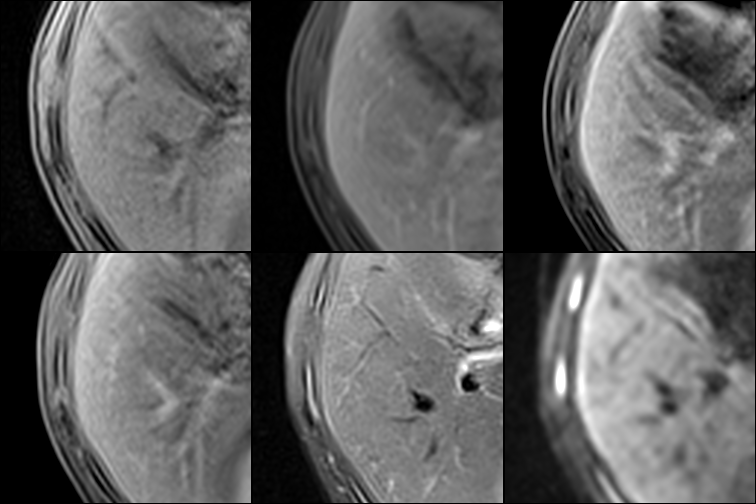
Hepatic MRI with gadolinium, a panel of six enlarged axial views of the same region.
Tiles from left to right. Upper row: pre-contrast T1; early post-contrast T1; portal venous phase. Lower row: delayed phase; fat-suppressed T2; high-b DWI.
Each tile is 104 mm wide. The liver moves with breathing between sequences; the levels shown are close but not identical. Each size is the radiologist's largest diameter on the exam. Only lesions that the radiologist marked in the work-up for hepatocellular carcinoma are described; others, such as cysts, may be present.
No hepatocellular carcinoma was diagnosed in this patient. No cirrhosis was recorded.